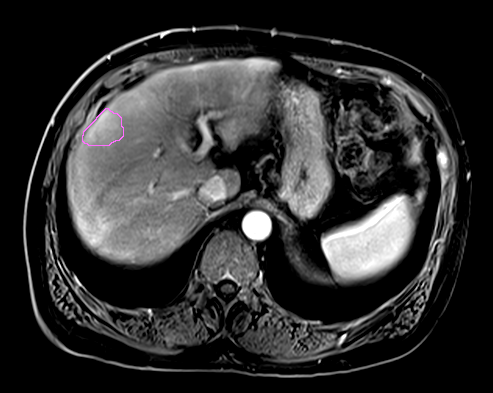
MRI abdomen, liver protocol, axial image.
Portal venous phase T1 with fat suppression.
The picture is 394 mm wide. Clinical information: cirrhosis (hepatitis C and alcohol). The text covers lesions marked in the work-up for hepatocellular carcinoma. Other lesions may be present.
Findings: 3.5 cm segment VIII lesion. It is brighter than the liver in the portal venous phase and has no enhancing capsule. The radiologist also recorded washout in the portal venous phase, which is hard to see on this image.
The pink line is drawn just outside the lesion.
Summary: Reading of the full exam: LI-RADS LR-5. Biopsy showed well differentiated hepatocellular carcinoma.